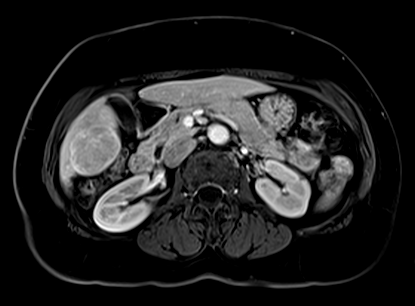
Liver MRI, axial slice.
Fat-suppressed T1, portal venous phase.
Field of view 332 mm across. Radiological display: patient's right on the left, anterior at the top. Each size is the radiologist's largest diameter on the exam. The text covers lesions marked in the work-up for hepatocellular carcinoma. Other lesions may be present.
- Findings: There is a 4.7 cm segment 5 mass. It is darker than the liver in the portal venous phase (washout) and is bordered by an enhancing capsule.
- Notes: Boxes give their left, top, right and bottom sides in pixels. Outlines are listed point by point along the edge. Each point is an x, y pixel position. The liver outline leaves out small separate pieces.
- Position: Position of the mass: left=71, top=127, right=117, bottom=174.
- Impression: On the whole exam it was read as LI-RADS LR-5. Tissue diagnosis: well differentiated HCC.
The liver's border passes through (104, 94) (109, 107) (119, 115) (123, 122) (122, 154) (119, 161) (107, 172) (101, 174) (76, 175) (70, 191) (61, 184) (61, 180) (58, 175) (56, 148) (59, 145) (59, 138) (71, 120) (79, 112) (97, 97). A separate part of the liver in this plane: (225, 77) (254, 78) (264, 84) (267, 84) (270, 90) (265, 92) (263, 95) (231, 95) (205, 99) (147, 98) (138, 92) (138, 89) (141, 87) (162, 84) (165, 82) (206, 81).